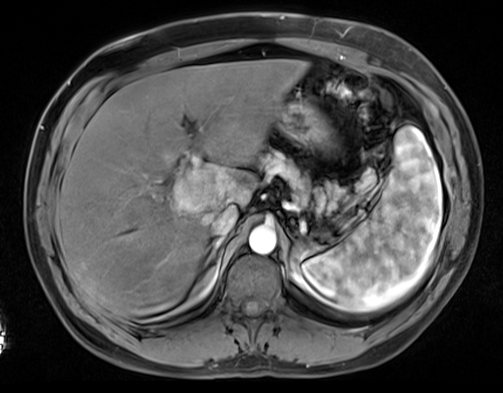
MRI abdomen, liver protocol, axial slice.
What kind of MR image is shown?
T1 fat-sat after contrast, arterial phase.
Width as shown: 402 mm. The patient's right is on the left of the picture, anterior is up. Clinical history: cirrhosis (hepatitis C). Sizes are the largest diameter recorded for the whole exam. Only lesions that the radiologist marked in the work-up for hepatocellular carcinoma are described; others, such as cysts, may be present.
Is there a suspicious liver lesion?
A 1.9 cm observation in segment VII is seen. It is brighter than the liver in the arterial phase. This image shows an observation of 7.0 cm in segment I. It enhances more than the liver in the arterial phase.
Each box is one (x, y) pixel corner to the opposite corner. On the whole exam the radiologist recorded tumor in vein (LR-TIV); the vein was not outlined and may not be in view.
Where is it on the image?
Bounding box of the observation in segment VII: (72, 262) to (85, 283). Position of the observation in segment I: (174, 164) to (250, 225).